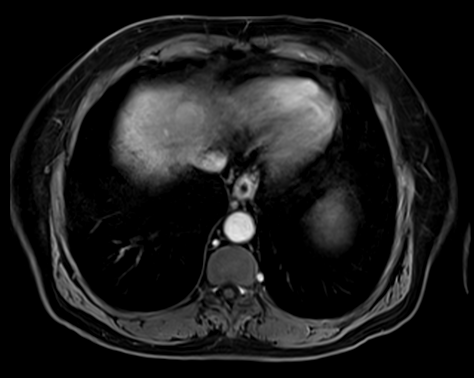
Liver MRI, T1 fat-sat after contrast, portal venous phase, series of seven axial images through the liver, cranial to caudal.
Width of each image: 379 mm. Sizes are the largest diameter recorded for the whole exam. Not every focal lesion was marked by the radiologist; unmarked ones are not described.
Image 1 of 7
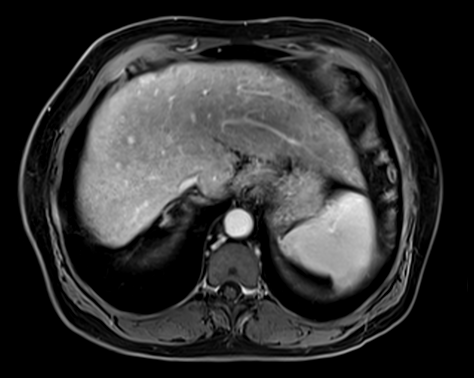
Image 2 of 7
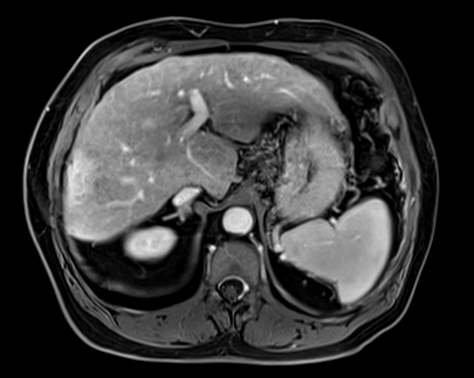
Image 3 of 7: A 63 mm mass in segments V, VI, VII and VIII stays brighter than the liver in the portal venous phase (no washout) and has no enhancing capsule.
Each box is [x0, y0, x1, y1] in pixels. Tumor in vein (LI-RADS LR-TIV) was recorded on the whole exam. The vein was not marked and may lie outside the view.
The mass lies within [66, 153, 98, 210].
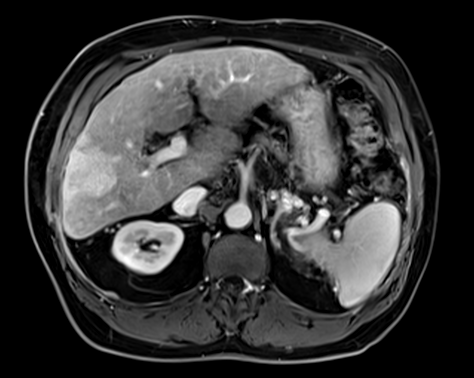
Image 4 of 7: The mass is seen again. Position of the mass: [62, 133, 116, 208].
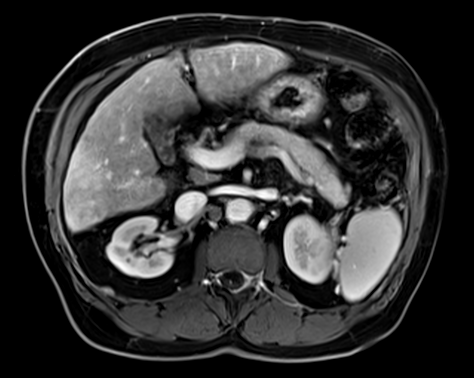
Image 5 of 7: The mass is seen again. Bounding box of the mass: [66, 156, 103, 192].
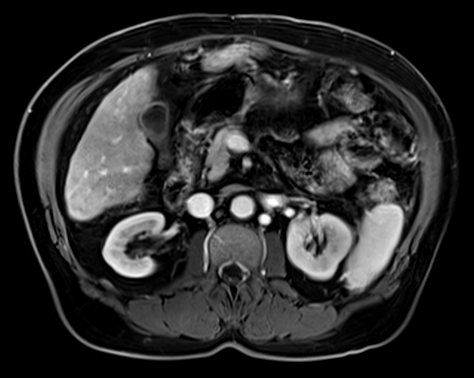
Image 6 of 7
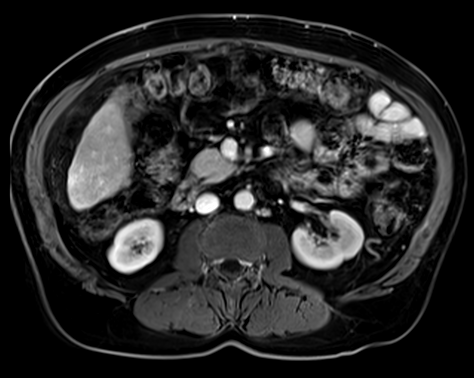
Image 7 of 7
- Impression: One lesion marked on this exam: mass of 63 mm in segments V, VI, VII and VIII, biopsy-proven HCC. Background: cirrhosis. The radiologist recorded extensive cirrhotic distortion, a nodular contour and varices as a sign of portal hypertension.